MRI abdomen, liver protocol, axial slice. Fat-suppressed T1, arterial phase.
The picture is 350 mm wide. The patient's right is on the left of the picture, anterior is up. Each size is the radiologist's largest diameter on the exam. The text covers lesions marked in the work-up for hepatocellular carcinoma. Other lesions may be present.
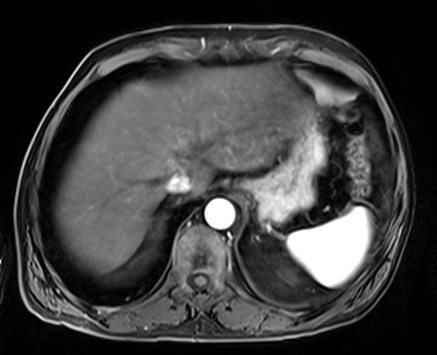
- Impression: No hepatocellular carcinoma was diagnosed in this patient. Chronic liver disease without cirrhosis.
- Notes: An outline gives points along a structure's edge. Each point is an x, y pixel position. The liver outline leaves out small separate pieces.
Liver outline: 239,70 275,72 279,75 281,81 282,103 278,114 267,123 249,127 234,133 227,133 208,146 199,150 196,153 197,158 209,169 211,173 207,183 198,192 192,192 195,189 195,184 188,172 176,169 171,170 164,181 162,193 147,213 138,244 125,258 111,265 93,264 84,258 74,247 65,229 62,200 65,185 73,162 80,148 84,144 91,126 105,106 119,91 134,84 145,83 148,81 173,81 189,72.